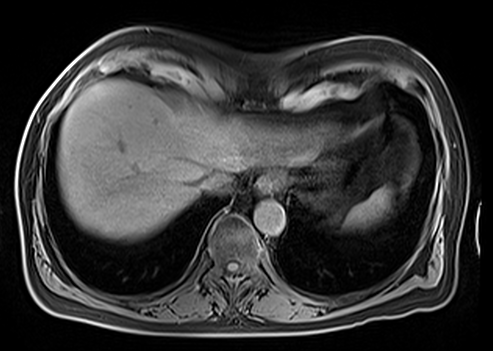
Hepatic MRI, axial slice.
Fat-suppressed T1 before contrast.
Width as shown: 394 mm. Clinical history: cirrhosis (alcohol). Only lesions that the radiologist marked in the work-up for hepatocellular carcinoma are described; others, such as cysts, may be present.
Findings: 30 mm segment VII observation. It is hypointense on pre-contrast T1. This slice passes off its center.
Conclusion: On the whole exam it was read as LI-RADS category LR-5 (definitely HCC). Biopsy showed poorly differentiated hepatocellular carcinoma.